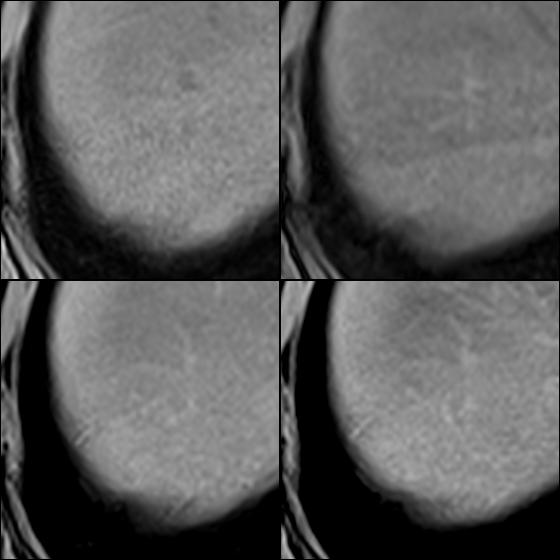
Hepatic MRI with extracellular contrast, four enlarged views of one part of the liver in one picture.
Tiles from left to right. Upper row: pre-contrast T1; arterial phase. Lower row: portal venous phase; delayed phase.
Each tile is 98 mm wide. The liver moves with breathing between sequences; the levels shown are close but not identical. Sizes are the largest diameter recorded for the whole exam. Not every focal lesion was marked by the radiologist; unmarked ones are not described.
Impression: No hepatocellular carcinoma was diagnosed in this patient. Background: cirrhosis.